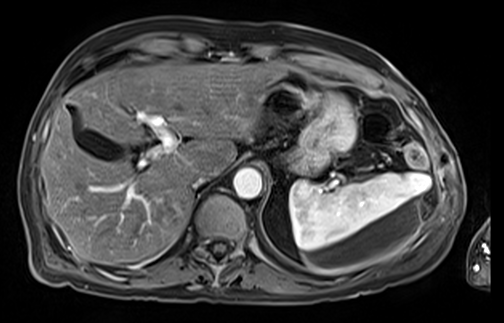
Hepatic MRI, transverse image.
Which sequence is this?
Arterial phase T1 with fat suppression.
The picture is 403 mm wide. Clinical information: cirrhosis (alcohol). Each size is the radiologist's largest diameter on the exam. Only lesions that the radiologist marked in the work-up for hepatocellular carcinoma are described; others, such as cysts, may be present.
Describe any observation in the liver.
3.5 cm lesion in segment 7. It shows arterial phase hyperenhancement.
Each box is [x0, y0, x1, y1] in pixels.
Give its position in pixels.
The lesion lies within [148, 194, 184, 227].
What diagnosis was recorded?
With all sequences, the radiologist's category is LI-RADS category LR-5 (definitely HCC). Tissue diagnosis: well differentiated HCC.